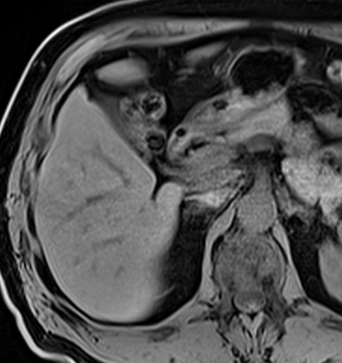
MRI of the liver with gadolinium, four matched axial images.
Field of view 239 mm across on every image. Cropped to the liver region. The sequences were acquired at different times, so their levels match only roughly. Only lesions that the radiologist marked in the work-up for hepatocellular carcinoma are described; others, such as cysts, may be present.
Image 1 of 4: Fat-suppressed T1 before contrast.
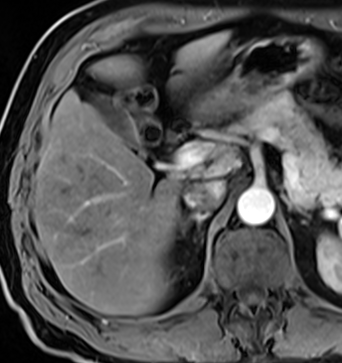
Image 2 of 4: T1 fat-sat after contrast, arterial phase.
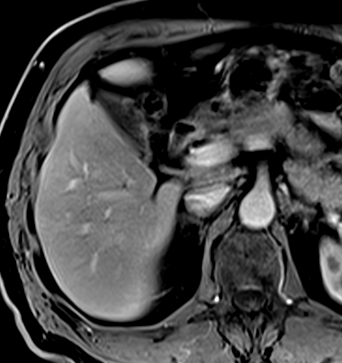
Image 3 of 4: Fat-suppressed T1, portal venous phase.
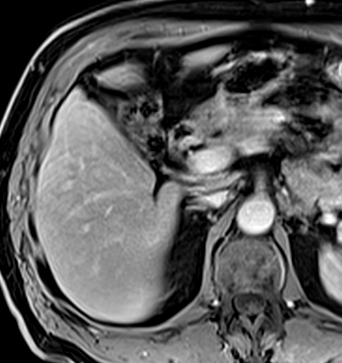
Image 4 of 4: T1 fat-sat after contrast, delayed phase.
No hepatocellular carcinoma was diagnosed in this patient. No cirrhosis was recorded.